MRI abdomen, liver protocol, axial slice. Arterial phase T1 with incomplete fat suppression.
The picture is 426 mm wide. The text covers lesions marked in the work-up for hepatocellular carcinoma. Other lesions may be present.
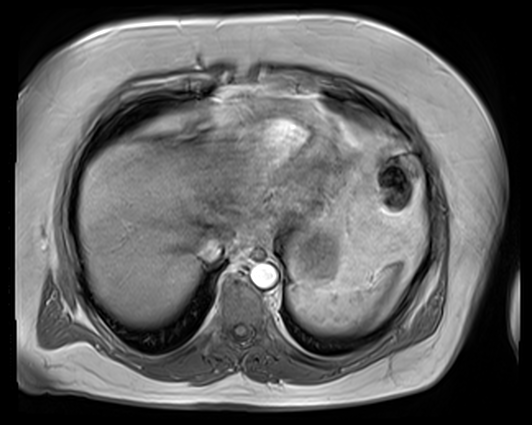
No hepatocellular carcinoma was diagnosed in this patient. The liver is cirrhotic.